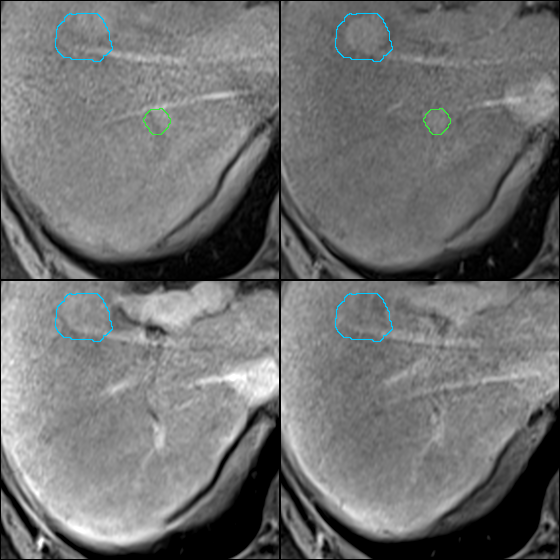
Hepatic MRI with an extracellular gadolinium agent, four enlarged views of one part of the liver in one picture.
Top row, left to right: pre-contrast T1; arterial phase. Bottom row: portal venous phase; delayed phase.
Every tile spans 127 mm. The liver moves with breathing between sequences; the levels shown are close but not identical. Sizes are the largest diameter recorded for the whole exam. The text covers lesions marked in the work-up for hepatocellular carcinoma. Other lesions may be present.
This image shows an observation of 1.1 cm in segment 6. It is about isointense to the liver on pre-contrast T1. It shows arterial phase hyperenhancement. It has no correlate in the portal venous phase or in the delayed phase.
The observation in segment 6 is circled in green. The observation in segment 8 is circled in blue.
Major LI-RADS features recorded: arterial phase hyperenhancement. LR-3, intermediate probability of malignancy. The radiologist's working diagnosis was a dysplastic nodule. Also in view: an observation in segment 8 (LR-5, HCC by imaging).